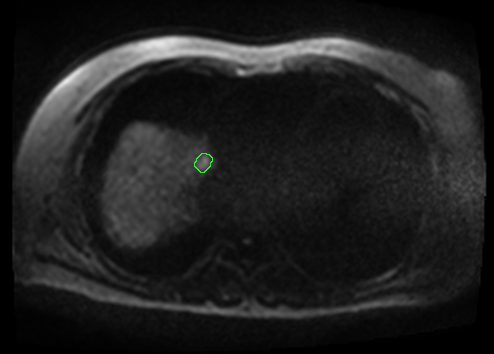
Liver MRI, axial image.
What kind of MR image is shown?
DWI at high b-value (b = 800).
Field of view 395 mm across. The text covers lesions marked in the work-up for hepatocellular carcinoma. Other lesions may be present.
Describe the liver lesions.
There is a 1.2 cm observation in segment 4. It is hyperintense on high b-value diffusion.
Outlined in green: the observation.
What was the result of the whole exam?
With all sequences, the radiologist's category is LR-4, probably HCC. Recorded as a presumed dysplastic nodule; not diagnosed as HCC.